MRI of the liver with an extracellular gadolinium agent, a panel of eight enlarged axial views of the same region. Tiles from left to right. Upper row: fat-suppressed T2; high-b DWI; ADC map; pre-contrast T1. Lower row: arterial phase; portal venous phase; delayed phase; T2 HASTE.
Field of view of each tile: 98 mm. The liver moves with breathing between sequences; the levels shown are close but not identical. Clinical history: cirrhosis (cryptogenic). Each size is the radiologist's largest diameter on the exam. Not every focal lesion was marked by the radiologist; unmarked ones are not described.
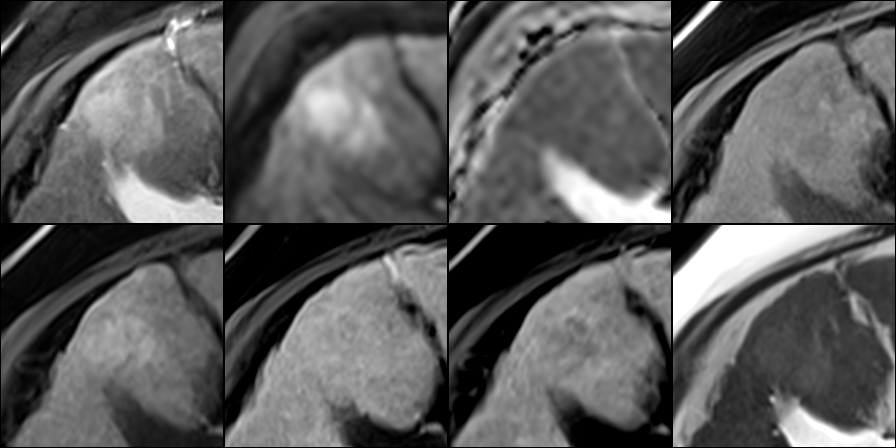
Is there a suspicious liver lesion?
This image shows a 45 mm lesion in segment 4. It is hyperintense on high b-value diffusion. It enhances more than the liver in the arterial phase. It is about isointense to the liver in the portal venous phase and has no enhancing capsule. It is partly darker than the liver in the delayed phase (subtle washout). It has no correlate on the ADC map or on pre-contrast T1.
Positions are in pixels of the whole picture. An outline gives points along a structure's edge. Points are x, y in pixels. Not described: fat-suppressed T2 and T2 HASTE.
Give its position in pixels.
On the high-b DWI tile, the outline of the lesion runs through 327,83 361,95 373,107 373,114 384,133 379,146 361,153 341,153 318,134 307,111 307,92. On the portal venous phase tile, the outline of the lesion runs through 318,305 331,305 339,310 355,313 383,330 386,335 386,369 381,374 369,374 347,366 327,364 314,357 301,325 306,314.
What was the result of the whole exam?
Lesion of 45 mm in segment 4. Major LI-RADS features recorded: arterial phase hyperenhancement and washout. LR-5, definitely HCC. HCC by imaging criteria.